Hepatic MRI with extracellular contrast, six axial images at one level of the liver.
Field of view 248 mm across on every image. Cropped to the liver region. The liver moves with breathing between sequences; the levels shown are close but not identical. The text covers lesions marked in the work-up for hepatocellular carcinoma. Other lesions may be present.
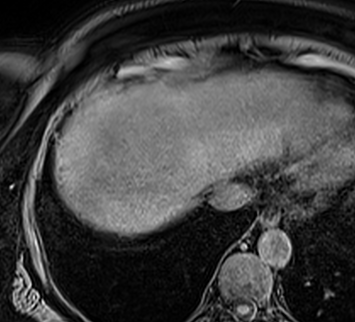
Image 1: Pre-contrast T1 with fat suppression.
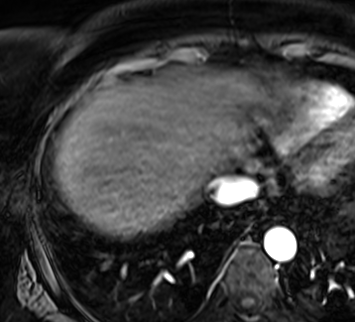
Image 2: First of three arterial acquisitions.
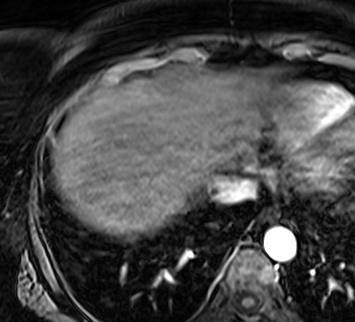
Image 3: Second of three arterial acquisitions.
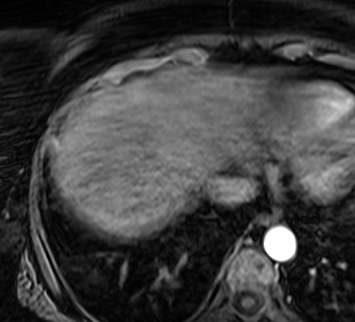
Image 4: Third of three arterial acquisitions.
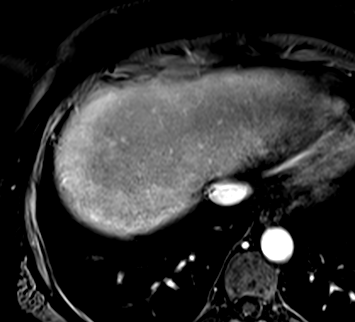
Image 5: T1 fat-sat after contrast, portal venous phase.
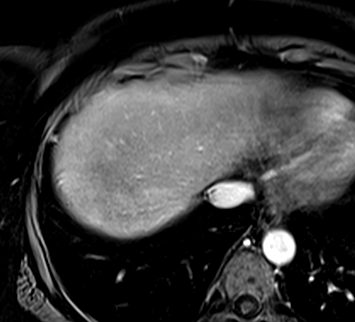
Image 6: Delayed phase T1 with fat suppression.
- Impression: No HCC was found on this exam. The liver is cirrhotic.